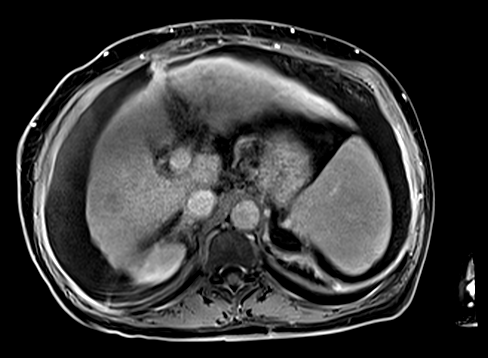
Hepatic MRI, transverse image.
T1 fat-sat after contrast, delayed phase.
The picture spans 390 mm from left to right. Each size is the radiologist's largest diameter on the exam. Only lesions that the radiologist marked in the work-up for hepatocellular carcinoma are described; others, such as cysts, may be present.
Description: This image shows a 15 mm lesion in segment 6. It is darker than the liver in the delayed phase (washout) and shows no capsule. Lesion of 18 mm in segment 3. It shows washout in the delayed phase and has no enhancing capsule. It is cut away from its widest part here.
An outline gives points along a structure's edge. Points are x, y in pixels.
Outline of the lesion in segment 6: (110, 195) (121, 204) (122, 209) (120, 211) (109, 211) (105, 206) (105, 202). The outline of the lesion in segment 3 runs through (208, 71) (213, 72) (211, 78) (203, 79) (203, 75).
Impression: Whole exam. The lesion in segment 6: LR-5, HCC by imaging. The lesion in segment 3: LR-5, HCC by imaging.